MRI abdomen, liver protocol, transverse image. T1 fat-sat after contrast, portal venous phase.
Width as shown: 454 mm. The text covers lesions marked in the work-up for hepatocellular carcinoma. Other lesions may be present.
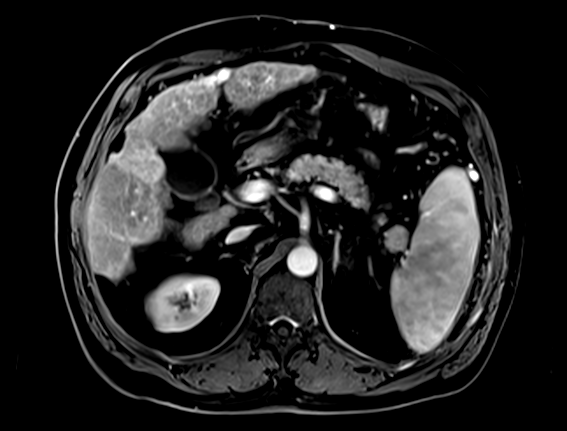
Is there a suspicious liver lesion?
A 4.8 cm segment 5 lesion is seen. It is brighter than the liver in the portal venous phase. The radiologist also recorded an enhancing capsule in the portal venous phase. Washout in the portal venous phase was recorded for this lesion but is not obvious on this image.
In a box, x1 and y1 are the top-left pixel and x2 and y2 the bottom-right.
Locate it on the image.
The lesion lies within x1=110 y1=149 x2=164 y2=181.
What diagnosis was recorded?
On the whole exam it was read as LR-5, definitely HCC. Tissue diagnosis: well differentiated HCC.